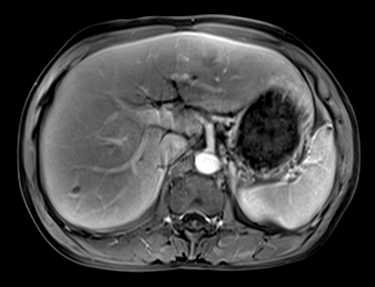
Hepatic MRI, axial image.
T1 fat-sat after contrast, delayed phase.
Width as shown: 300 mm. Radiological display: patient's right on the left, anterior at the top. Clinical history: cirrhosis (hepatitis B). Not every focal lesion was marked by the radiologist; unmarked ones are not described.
Reading: A lesion of 12 mm in segment 2 is seen. It has nearly the same signal as the liver in the delayed phase and has no enhancing capsule. The radiologist also recorded washout in the delayed phase, which is at most subtle on this image.
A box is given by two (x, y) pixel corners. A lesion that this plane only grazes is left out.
Position of the lesion: (176, 54)-(186, 62).
Impression: Reading of the full exam: LI-RADS LR-5. Diagnosed as hepatocellular carcinoma on imaging.